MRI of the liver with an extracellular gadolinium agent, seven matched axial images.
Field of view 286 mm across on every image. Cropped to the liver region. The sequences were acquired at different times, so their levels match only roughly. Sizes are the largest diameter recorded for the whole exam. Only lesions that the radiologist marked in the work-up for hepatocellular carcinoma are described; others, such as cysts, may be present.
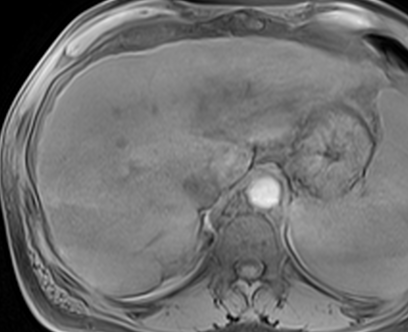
(1/7) Fat-suppressed T1 before contrast. The 12 mm segment 4 lesion cannot be told from the liver on pre-contrast T1.
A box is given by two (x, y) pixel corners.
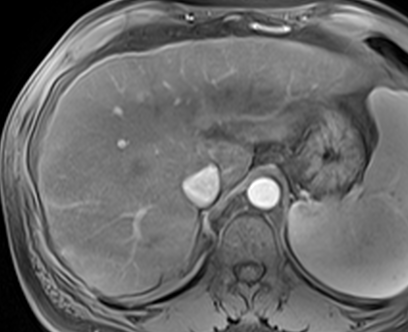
(2/7) Fat-suppressed T1, arterial phase. The lesion in segment 4 is brighter than the liver in the arterial phase. Position of the lesion in segment 4: (139, 93)-(151, 104).
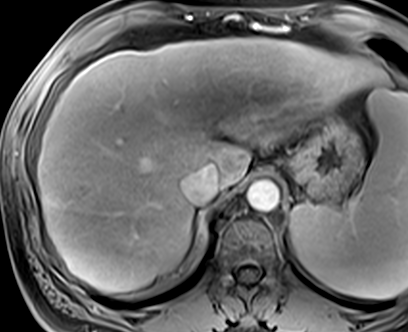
(3/7) T1 fat-sat after contrast, portal venous phase. The lesion in segment 4 shows subtle washout in the portal venous phase. Bounding box of the lesion in segment 4: (143, 91)-(156, 102).
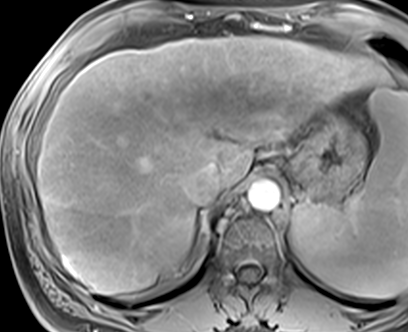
(4/7) T1 fat-sat after contrast, delayed phase. The lesion in segment 4 washes out in the delayed phase. The lesion in segment 4 lies within (141, 90)-(155, 104).
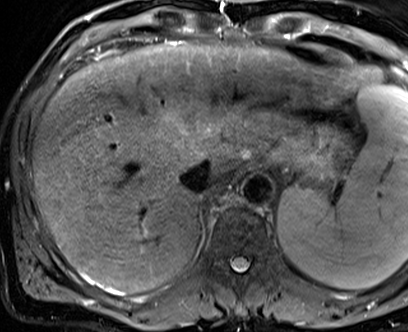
(5/7) Fat-suppressed T2. The lesion in segment 4 has no correlate on T2.
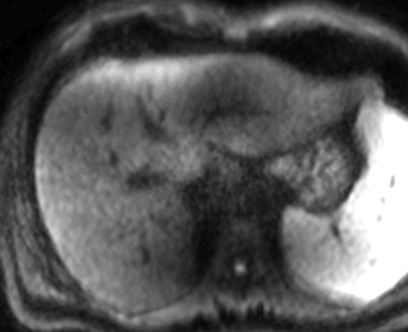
(6/7) Diffusion-weighted, high b-value, b600. The lesion in segment 4 is not visible on high b-value diffusion.
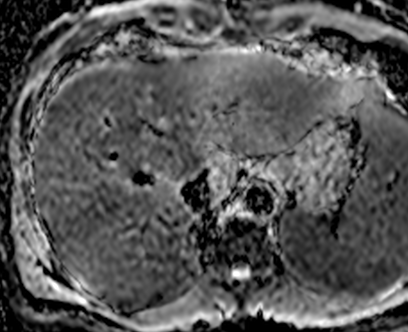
(7/7) ADC map. The lesion in segment 4 cannot be told from the liver on the ADC map.
An enhancing capsule was recorded for this lesion. There is no restricted diffusion. LI-RADS LR-5. Diagnosed as hepatocellular carcinoma on imaging. Also in view: an 18 mm segment 7 lesion (LR-5, HCC by imaging). A further 13 mm lesion in segment 7 is also in view (LR-5, HCC by imaging).